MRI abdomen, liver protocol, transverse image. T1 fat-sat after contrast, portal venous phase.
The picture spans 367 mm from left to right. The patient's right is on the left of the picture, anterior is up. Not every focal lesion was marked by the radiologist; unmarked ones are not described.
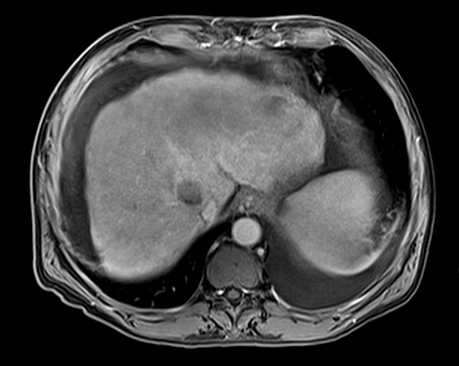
FINDINGS: Lesion of 28 mm in segment 8. It is darker than the liver in the portal venous phase. An enhancing capsule in the portal venous phase was recorded for this lesion.
IMPRESSION: With all sequences, the radiologist's category is LI-RADS LR-5. Biopsy: hepatocellular carcinoma.